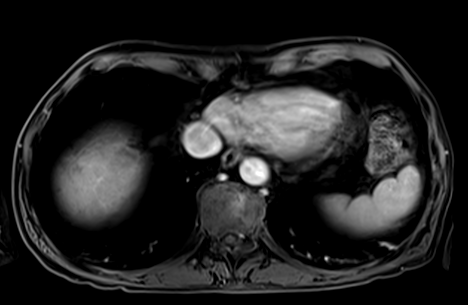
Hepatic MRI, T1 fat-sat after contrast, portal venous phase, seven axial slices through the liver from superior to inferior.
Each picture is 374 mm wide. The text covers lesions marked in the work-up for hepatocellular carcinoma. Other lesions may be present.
(1/7)
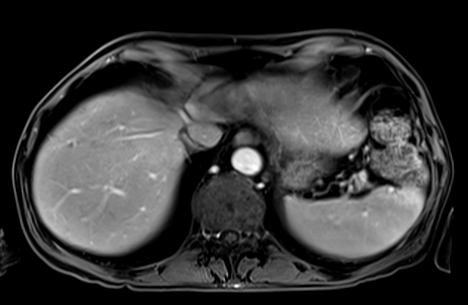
(2/7)
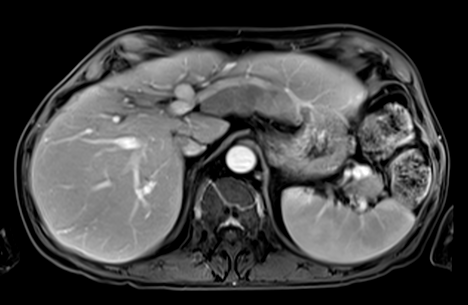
(3/7)
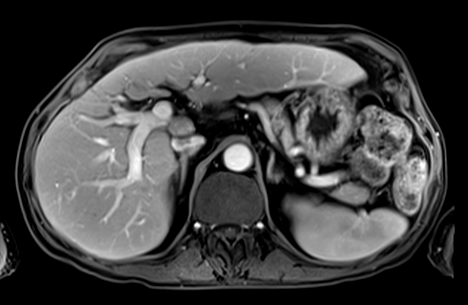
(4/7)
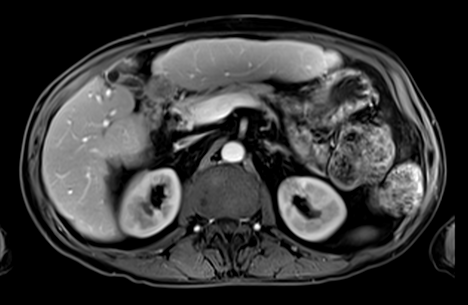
(5/7) A lesion of 26 mm in segment III is darker than the liver in the portal venous phase (washout).
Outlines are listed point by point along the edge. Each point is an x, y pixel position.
Outline of the 26 mm lesion in segment III: (157, 72) (167, 72) (177, 85) (178, 96) (174, 102) (169, 104) (157, 104) (145, 93) (145, 86) (148, 80).
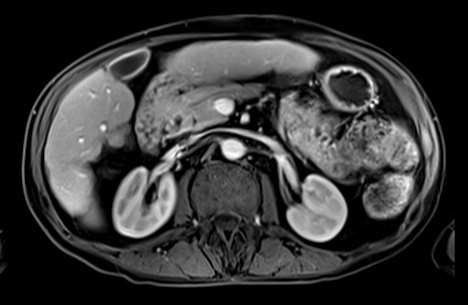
(6/7)
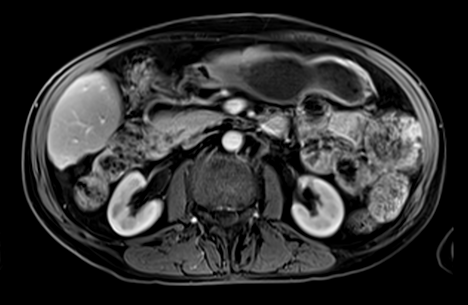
(7/7)
FINDINGS: The 12 mm lesion in segment III is not visible in the portal venous phase.
Impression: Marked on the whole exam (two): 12 mm lesion in segment III, LR-4, presumed dysplastic nodule; 26 mm segment III lesion, LR-5, biopsy-proven HCC. Single tumor, early stage by the Barcelona criteria. The liver is cirrhotic. The radiologist recorded extensive cirrhotic distortion and a nodular contour.